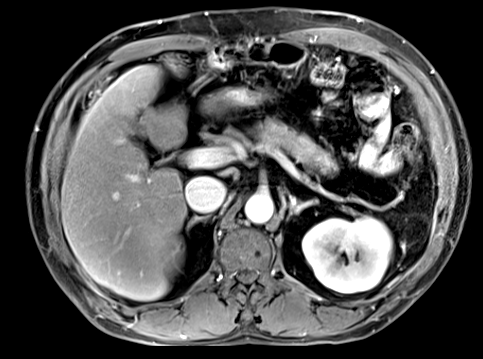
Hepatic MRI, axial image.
Portal venous phase T1 with fat suppression.
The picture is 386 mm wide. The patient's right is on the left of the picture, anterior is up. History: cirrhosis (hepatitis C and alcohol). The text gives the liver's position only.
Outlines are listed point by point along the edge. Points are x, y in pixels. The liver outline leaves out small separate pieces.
The liver's border passes through (144, 68) (157, 69) (155, 91) (153, 97) (148, 101) (151, 112) (160, 113) (169, 110) (176, 110) (181, 118) (183, 128) (182, 138) (170, 146) (156, 144) (150, 138) (141, 134) (130, 134) (125, 136) (141, 152) (143, 157) (142, 167) (148, 173) (153, 175) (169, 171) (173, 172) (177, 176) (178, 189) (184, 203) (183, 216) (175, 233) (178, 244) (177, 254) (169, 266) (167, 281) (163, 289) (152, 296) (141, 296) (130, 292) (120, 291) (111, 283) (95, 276) (87, 268) (81, 260) (74, 242) (70, 237) (70, 229) (66, 220) (64, 204) (65, 184) (67, 173) (72, 161) (72, 153) (81, 137) (86, 121) (102, 100) (118, 83) (134, 72).